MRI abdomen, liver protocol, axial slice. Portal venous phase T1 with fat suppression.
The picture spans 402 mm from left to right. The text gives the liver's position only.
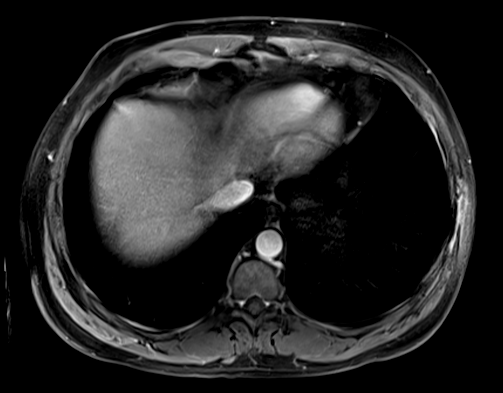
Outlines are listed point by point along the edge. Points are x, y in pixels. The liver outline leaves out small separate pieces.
The liver's border passes through 126,103 154,106 178,112 212,111 222,109 230,103 231,109 222,130 222,139 232,157 246,169 246,171 230,176 206,197 200,200 192,209 194,213 206,213 213,215 199,233 173,253 158,262 147,266 132,265 121,258 112,249 107,240 100,219 96,188 94,185 94,164 96,161 100,137 114,110 121,104.